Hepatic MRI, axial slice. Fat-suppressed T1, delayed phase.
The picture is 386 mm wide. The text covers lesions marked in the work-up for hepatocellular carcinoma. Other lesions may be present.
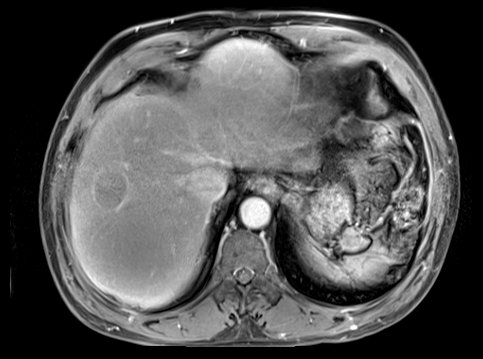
FINDINGS: A 3.7 cm segment 8 mass is seen. It is darker than the liver in the delayed phase (washout) and is bordered by an enhancing capsule.
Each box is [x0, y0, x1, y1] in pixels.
Position of the mass: [93, 169, 125, 210].
Conclusion: Reading of the full exam: LI-RADS category LR-5 (definitely HCC). Tissue diagnosis: moderately differentiated HCC.